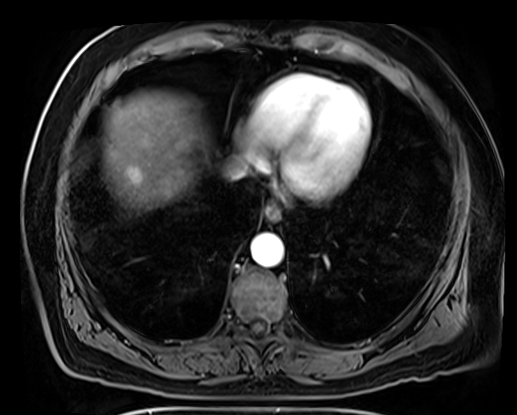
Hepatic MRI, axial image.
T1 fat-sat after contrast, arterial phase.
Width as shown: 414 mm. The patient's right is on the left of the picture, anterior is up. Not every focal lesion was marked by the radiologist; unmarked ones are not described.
19 mm segment 8 observation. It is hyperenhancing in the arterial phase.
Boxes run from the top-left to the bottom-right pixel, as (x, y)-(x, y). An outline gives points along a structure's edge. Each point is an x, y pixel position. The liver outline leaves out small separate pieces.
The observation lies within (127, 167)-(141, 184). Reading of the full exam: LI-RADS category LR-4 (probably HCC). The radiologist's working diagnosis was a dysplastic nodule.
The outline of the liver runs through (143, 93) (164, 93) (186, 99) (193, 110) (196, 126) (196, 138) (187, 154) (187, 166) (190, 175) (190, 182) (187, 188) (182, 193) (166, 202) (154, 204) (148, 207) (133, 207) (123, 201) (116, 194) (106, 175) (107, 125) (116, 109) (123, 102).